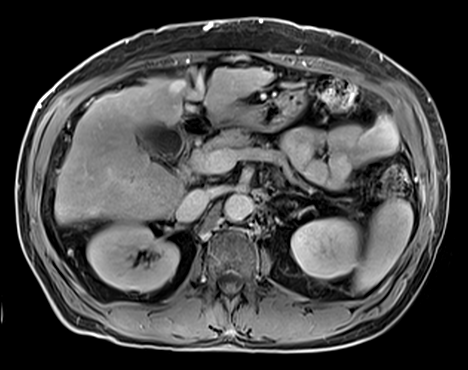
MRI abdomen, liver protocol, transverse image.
T1 fat-sat after contrast, delayed phase.
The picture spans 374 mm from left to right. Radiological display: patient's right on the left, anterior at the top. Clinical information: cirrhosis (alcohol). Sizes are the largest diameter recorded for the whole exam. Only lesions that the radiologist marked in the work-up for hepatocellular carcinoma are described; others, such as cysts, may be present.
Findings: There is a 1.0 cm lesion in segment VI. It stays brighter than the liver in the delayed phase (no washout) and has no enhancing capsule.
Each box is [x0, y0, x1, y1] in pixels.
Bounding box of the lesion: [92, 207, 100, 214].